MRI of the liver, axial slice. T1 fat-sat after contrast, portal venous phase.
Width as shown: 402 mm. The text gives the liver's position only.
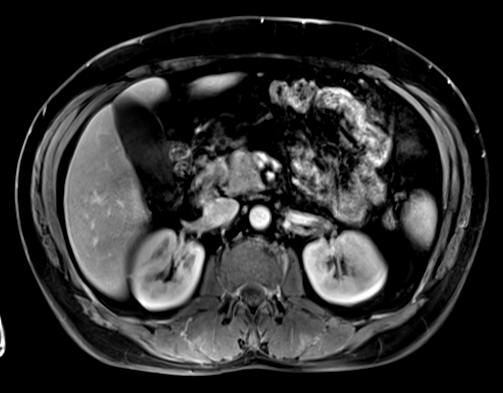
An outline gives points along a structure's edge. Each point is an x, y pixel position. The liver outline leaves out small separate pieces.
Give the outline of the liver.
The outline of the liver runs through 109,107 109,124 117,138 119,151 131,173 139,201 145,213 145,219 127,243 124,250 124,291 122,295 113,294 106,290 93,278 80,261 76,246 70,233 69,219 66,214 65,203 65,194 70,184 71,168 79,146 86,134 86,130 93,122 96,115. A separate part of the liver in this plane: 152,78 157,78 161,81 161,88 153,96 149,98 140,98 125,92 138,83. A separate part of the liver in this plane: 223,76 231,77 225,83 217,87 207,88 200,82 207,78.